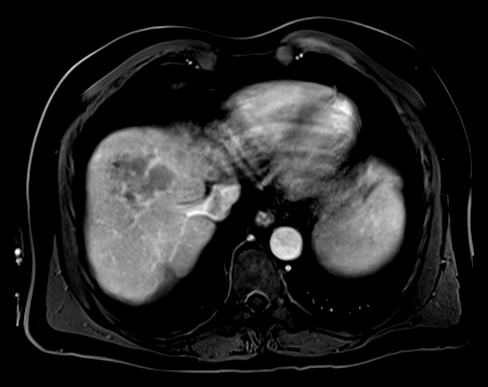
MRI of the liver, transverse image.
T1 fat-sat after contrast, delayed phase.
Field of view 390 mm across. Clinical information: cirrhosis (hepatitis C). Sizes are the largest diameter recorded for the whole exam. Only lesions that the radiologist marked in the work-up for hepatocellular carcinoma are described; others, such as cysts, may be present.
Findings: A 70 mm observation in segment VIII is seen. It shows washout in the delayed phase. An enhancing capsule in the delayed phase was recorded for this lesion.
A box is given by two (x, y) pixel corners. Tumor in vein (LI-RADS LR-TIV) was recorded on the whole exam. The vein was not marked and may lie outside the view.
The observation lies within (105, 145)-(175, 214).
Impression: Recorded as hepatocellular carcinoma.